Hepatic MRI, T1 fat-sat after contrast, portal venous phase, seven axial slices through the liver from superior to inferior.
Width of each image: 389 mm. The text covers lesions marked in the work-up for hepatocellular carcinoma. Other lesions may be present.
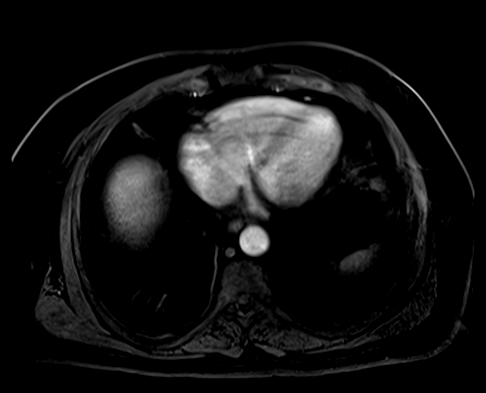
(1/7)
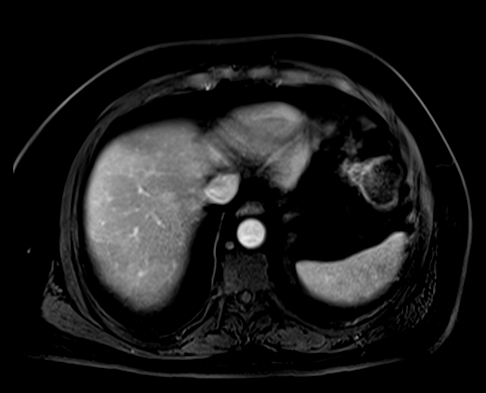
(2/7)
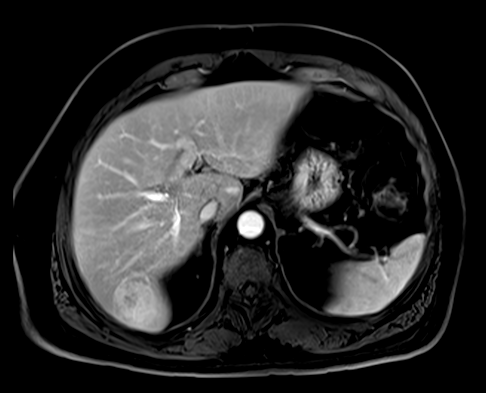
(3/7) A 5.0 cm lesion in segments 6 and 7 stays brighter than the liver in the portal venous phase (no washout). A 1.4 cm lesion in segment 1 remains hyperintense to the liver in the portal venous phase without washout and has no enhancing capsule.
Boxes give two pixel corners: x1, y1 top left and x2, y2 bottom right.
The lesion in segments 6 and 7 lies within x1=112 y1=282 x2=156 y2=325. Position of the lesion in segment 1: x1=225 y1=188 x2=238 y2=195.
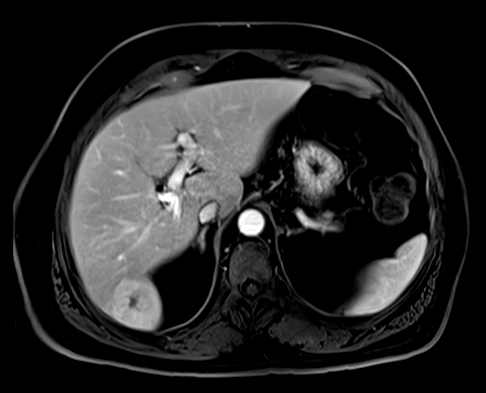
(4/7) The lesion in segments 6 and 7 is seen again. Position of the lesion in segments 6 and 7: x1=114 y1=279 x2=162 y2=328.
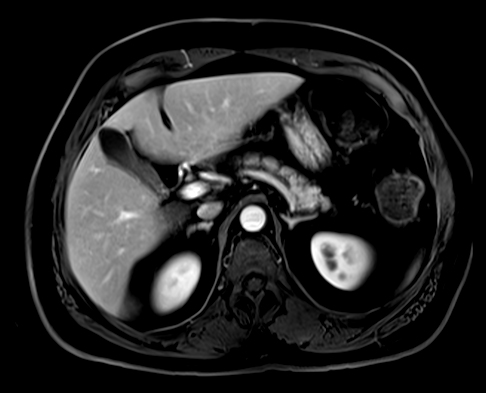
(5/7)
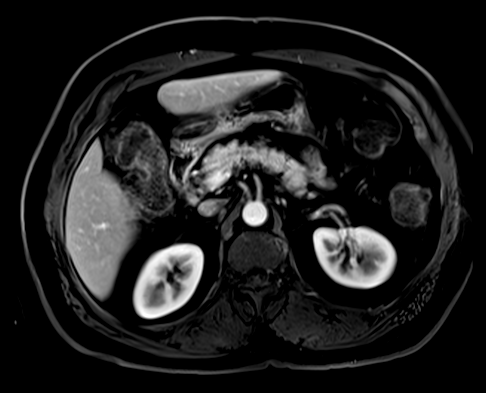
(6/7)
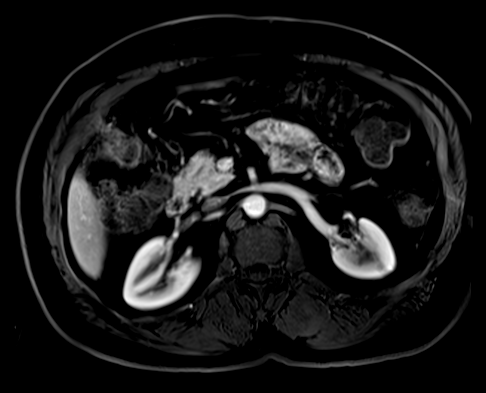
(7/7)
Two lesions marked on this exam: lesion of 1.4 cm in segment 1, LR-5, HCC by imaging; lesion of 5.0 cm in segments 6 and 7, LR-5, HCC by imaging. Single tumor with satellite nodules, beyond early stage by the Barcelona criteria. The liver is cirrhotic. The radiologist recorded mild cirrhotic distortion.